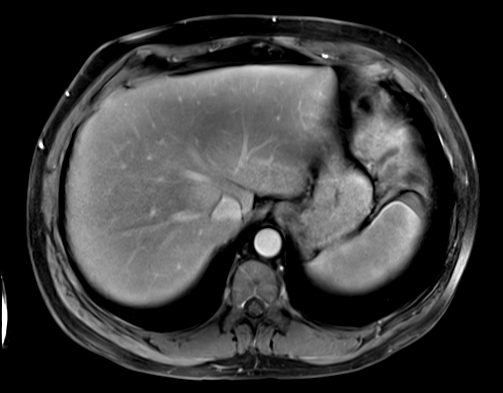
Liver MRI, transverse image.
Portal venous phase T1 with fat suppression.
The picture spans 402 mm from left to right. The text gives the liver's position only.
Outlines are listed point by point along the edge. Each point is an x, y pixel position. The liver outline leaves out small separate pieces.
Liver outline: 250,68 323,68 329,70 333,77 333,89 328,105 324,111 320,133 307,164 304,167 302,180 298,187 292,193 272,196 257,192 240,180 227,177 227,182 237,187 243,193 249,193 252,196 252,200 246,208 245,213 242,214 239,199 234,194 226,192 220,193 218,198 214,201 208,216 208,221 235,221 238,222 238,224 229,236 219,241 213,247 206,262 194,278 176,295 167,300 157,303 132,303 104,293 95,287 87,279 78,265 69,231 69,193 73,160 78,146 91,126 113,104 136,92 155,86 210,75 220,71.